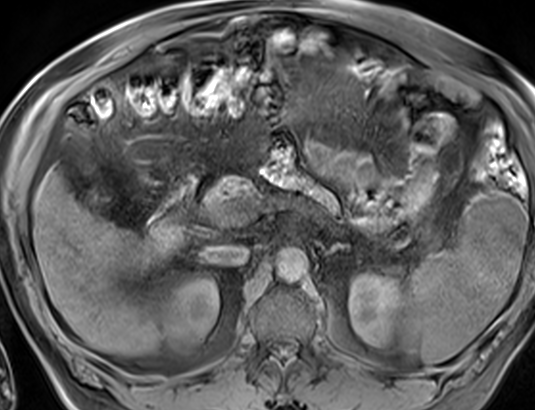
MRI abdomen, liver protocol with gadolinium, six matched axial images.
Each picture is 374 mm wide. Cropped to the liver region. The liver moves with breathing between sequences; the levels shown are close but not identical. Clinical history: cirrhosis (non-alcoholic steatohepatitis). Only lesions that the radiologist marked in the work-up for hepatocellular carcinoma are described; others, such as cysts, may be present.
1. Fat-suppressed T1 before contrast.
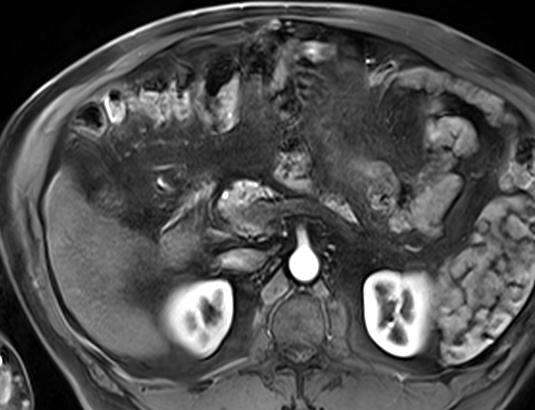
2. Arterial phase T1 with fat suppression.
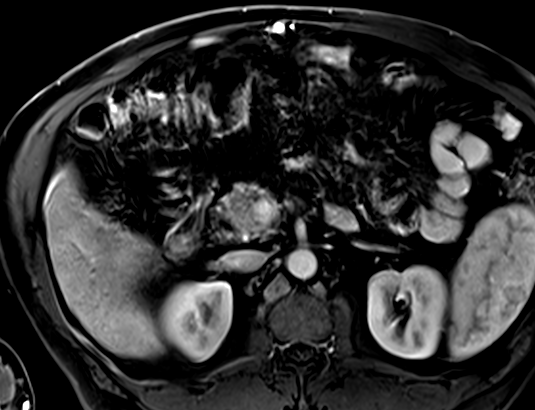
3. Fat-suppressed T1, portal venous phase.
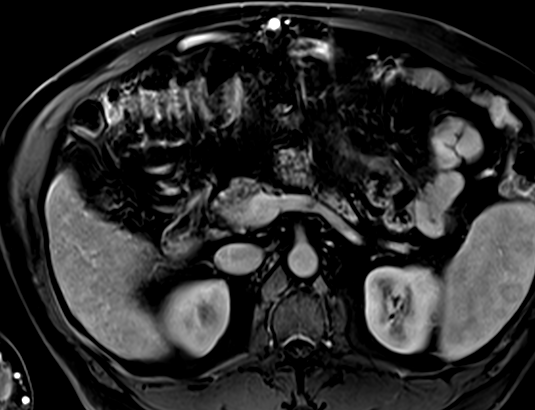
4. Fat-suppressed T1, delayed phase.
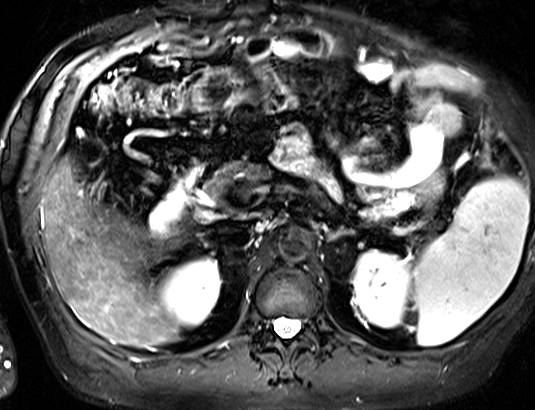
5. T2 with fat suppression.
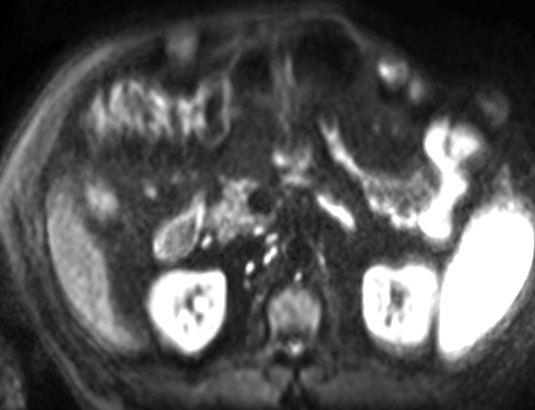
6. Diffusion-weighted, high b-value (b = 600 s/mm²).
This patient had no HCC.